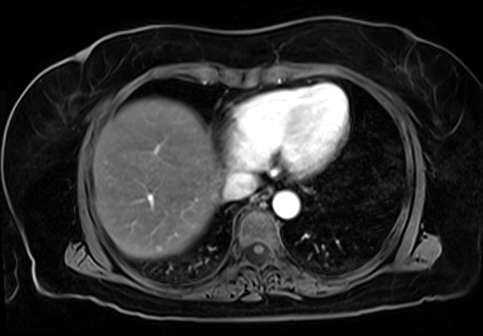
Hepatic MRI, axial image.
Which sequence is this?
Fat-suppressed T1, arterial phase.
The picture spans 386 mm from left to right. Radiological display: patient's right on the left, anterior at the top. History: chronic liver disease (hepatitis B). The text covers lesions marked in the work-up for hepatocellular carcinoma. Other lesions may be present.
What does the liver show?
This patient had no HCC.
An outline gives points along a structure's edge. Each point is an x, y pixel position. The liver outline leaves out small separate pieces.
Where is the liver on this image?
The liver's border passes through (150, 100) (158, 100) (180, 106) (197, 119) (206, 133) (210, 146) (218, 161) (225, 170) (225, 179) (219, 206) (203, 229) (193, 239) (189, 247) (169, 255) (136, 256) (127, 252) (115, 243) (107, 231) (96, 201) (94, 176) (99, 142) (107, 127) (128, 107).